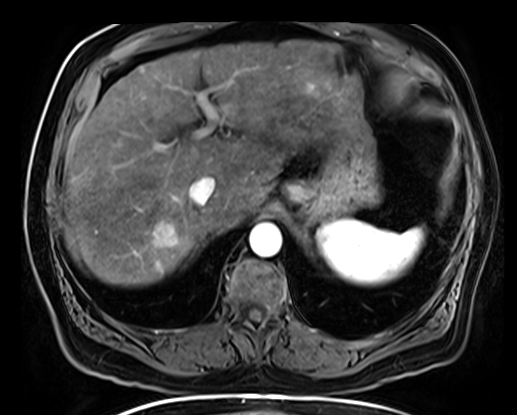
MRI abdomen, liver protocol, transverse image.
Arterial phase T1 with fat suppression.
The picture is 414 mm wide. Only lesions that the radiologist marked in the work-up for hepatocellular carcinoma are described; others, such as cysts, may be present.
Description: This image shows a 28 mm segment 7 nodule. It enhances more than the liver in the arterial phase.
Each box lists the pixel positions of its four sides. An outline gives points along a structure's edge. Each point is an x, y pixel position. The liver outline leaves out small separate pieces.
Bounding box of the nodule: left=151, top=221, right=177, bottom=249.
Summary: Reading of the full exam: LI-RADS category LR-5 (definitely HCC). Biopsy: well differentiated hepatocellular carcinoma.
Liver outline: (245, 45) (335, 47) (330, 65) (335, 86) (339, 88) (347, 80) (357, 80) (358, 106) (365, 128) (336, 134) (320, 140) (292, 142) (275, 134) (250, 131) (247, 128) (231, 125) (227, 120) (219, 96) (203, 73) (202, 64) (194, 85) (196, 116) (190, 123) (166, 138) (189, 143) (218, 138) (233, 143) (256, 143) (279, 148) (283, 151) (283, 157) (274, 173) (271, 185) (264, 197) (245, 219) (221, 230) (205, 233) (194, 242) (180, 261) (162, 276) (139, 284) (112, 283) (100, 277) (84, 252) (79, 229) (69, 212) (76, 156) (87, 120) (103, 98) (141, 67) (202, 49).